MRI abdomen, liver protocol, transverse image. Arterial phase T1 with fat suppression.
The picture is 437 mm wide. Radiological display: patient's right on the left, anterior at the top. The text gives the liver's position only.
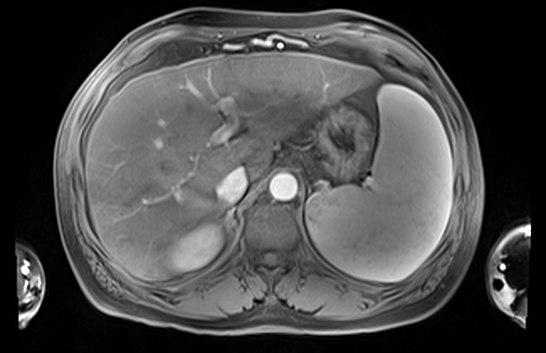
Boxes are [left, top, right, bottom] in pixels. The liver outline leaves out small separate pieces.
The liver lies within [89, 56, 377, 280].